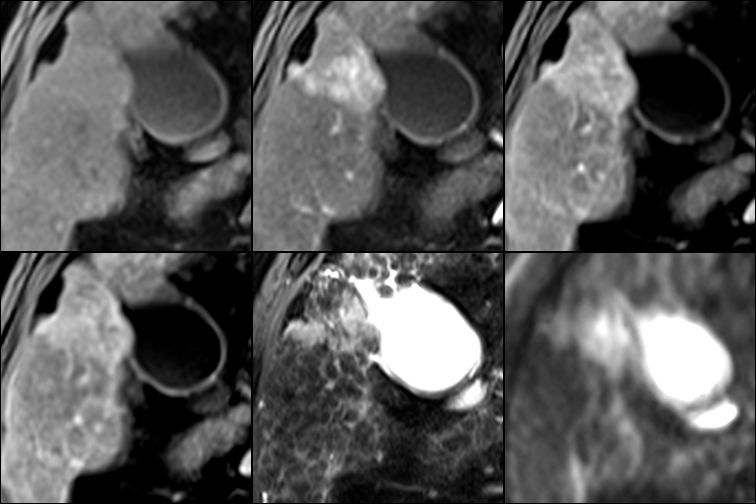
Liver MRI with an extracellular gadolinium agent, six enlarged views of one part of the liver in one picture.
Top row, left to right: pre-contrast T1; arterial phase; portal venous phase. Bottom row: delayed phase; fat-suppressed T2; high-b DWI.
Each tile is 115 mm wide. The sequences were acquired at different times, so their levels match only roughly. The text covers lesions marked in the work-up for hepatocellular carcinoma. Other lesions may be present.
This image shows a 48 mm lesion in segment 5. It is hyperenhancing in the arterial phase. It is brighter than the liver in the portal venous phase. It is brighter than the liver in the delayed phase. It is mildly hyperintense on T2. It is hyperintense on high b-value diffusion. It cannot be told from the liver on pre-contrast T1. The radiologist also recorded an enhancing capsule. Washout was recorded for this lesion but is not obvious on these views.
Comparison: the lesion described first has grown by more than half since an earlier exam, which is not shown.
Major features: arterial phase hyperenhancement, washout, an enhancing capsule and threshold growth. LR-5 (definitely HCC). Tissue diagnosis: well differentiated HCC.